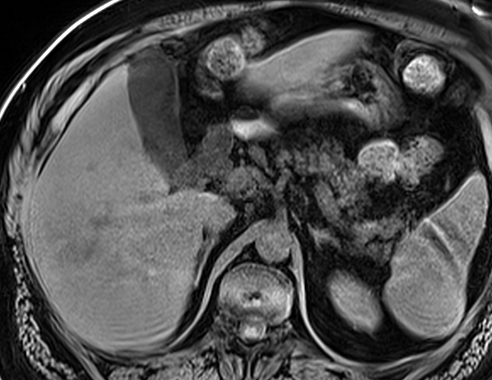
MRI abdomen, liver protocol with an extracellular gadolinium agent, six matched axial images.
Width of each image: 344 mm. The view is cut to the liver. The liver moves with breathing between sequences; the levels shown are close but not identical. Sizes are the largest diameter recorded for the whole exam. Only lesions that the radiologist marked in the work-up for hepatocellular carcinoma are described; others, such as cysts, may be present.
Image 1 of 6: Fat-suppressed T1 before contrast.
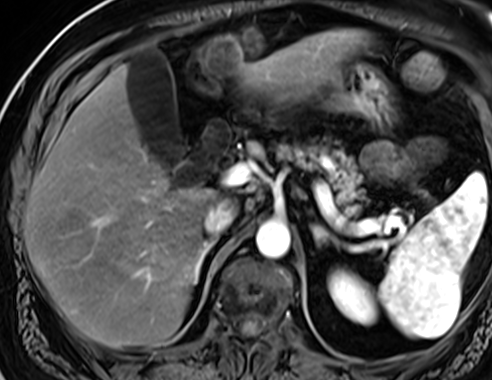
Image 2 of 6: Arterial phase T1 with fat suppression.
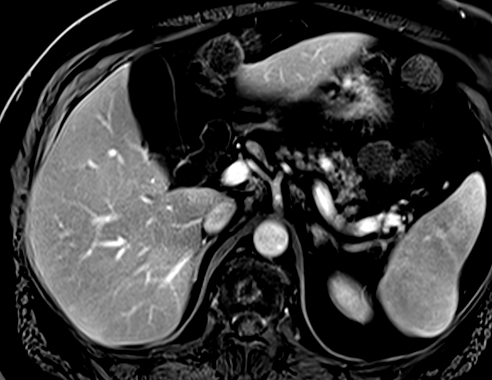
Image 3 of 6: Portal venous phase T1 with fat suppression.
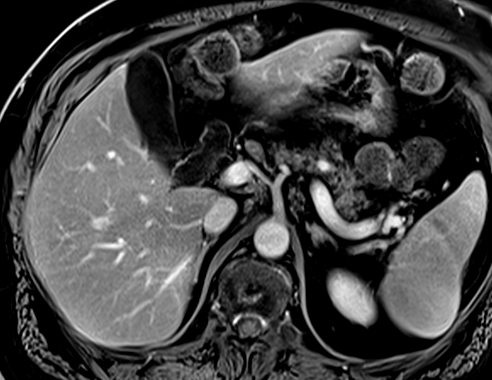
Image 4 of 6: Delayed phase T1 with fat suppression.
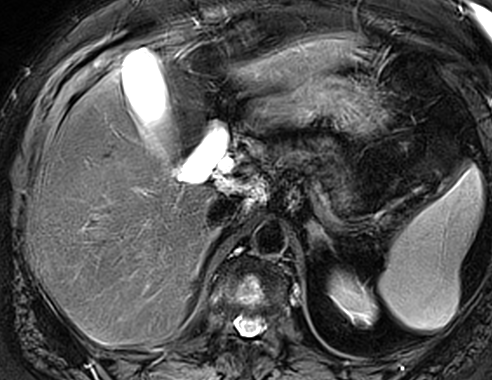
Image 5 of 6: T2 with fat suppression.
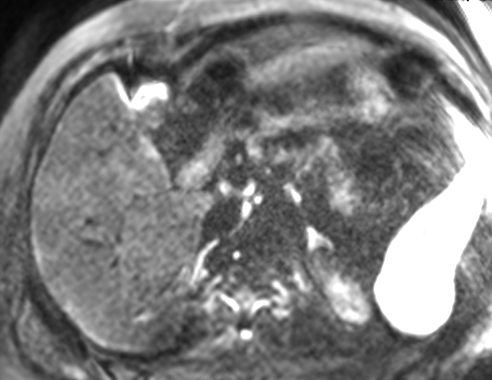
Image 6 of 6: DWI at high b-value, b800.
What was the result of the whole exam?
No hepatocellular carcinoma was diagnosed in this patient. Chronic liver disease without cirrhosis.